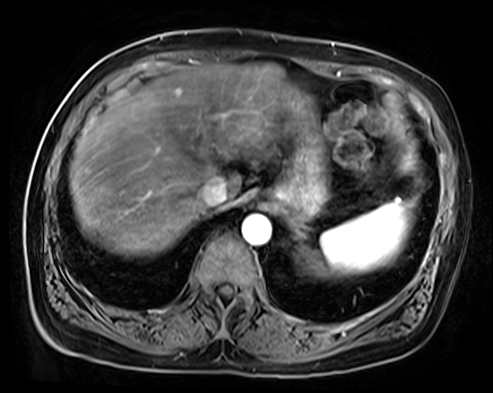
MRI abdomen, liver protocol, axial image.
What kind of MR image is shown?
T1 fat-sat after contrast, arterial phase.
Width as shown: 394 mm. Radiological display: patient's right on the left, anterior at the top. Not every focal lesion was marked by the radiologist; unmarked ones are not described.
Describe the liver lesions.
9 mm segment IV observation. It enhances more than the liver in the arterial phase.
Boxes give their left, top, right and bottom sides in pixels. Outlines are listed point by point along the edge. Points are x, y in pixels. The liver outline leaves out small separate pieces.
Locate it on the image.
The observation lies within left=175, top=88, right=181, bottom=96.
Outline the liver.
The outline of the liver runs through (228, 67) (275, 67) (281, 70) (286, 84) (288, 98) (294, 113) (282, 126) (274, 156) (267, 160) (249, 157) (224, 159) (220, 163) (220, 166) (225, 171) (233, 172) (240, 178) (235, 192) (232, 195) (230, 195) (229, 181) (222, 173) (214, 172) (200, 178) (196, 183) (194, 194) (205, 206) (204, 210) (192, 223) (185, 227) (162, 248) (156, 250) (121, 250) (105, 241) (93, 229) (85, 224) (79, 213) (76, 200) (76, 167) (80, 152) (86, 141) (106, 116) (144, 93) (157, 81) (174, 74) (194, 70).